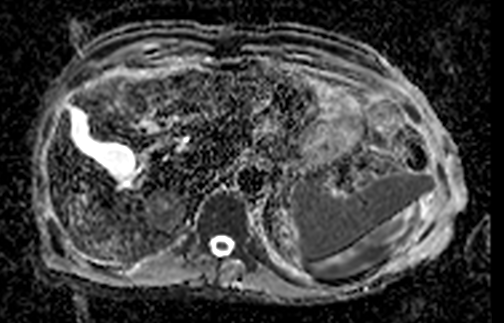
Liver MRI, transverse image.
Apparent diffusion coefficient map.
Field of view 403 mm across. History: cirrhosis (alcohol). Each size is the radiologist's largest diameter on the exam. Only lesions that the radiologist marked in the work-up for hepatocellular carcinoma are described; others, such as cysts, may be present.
FINDINGS: This image shows a lesion of 35 mm in segment VII. It has a higher ADC than the liver.
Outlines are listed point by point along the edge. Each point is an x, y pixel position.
The outline of the lesion runs through 157,191 171,193 180,199 185,207 183,218 172,230 162,230 155,227 149,216 149,207 146,204 146,200.
Impression: On the whole exam it was read as LI-RADS LR-5. Biopsy: well differentiated hepatocellular carcinoma.